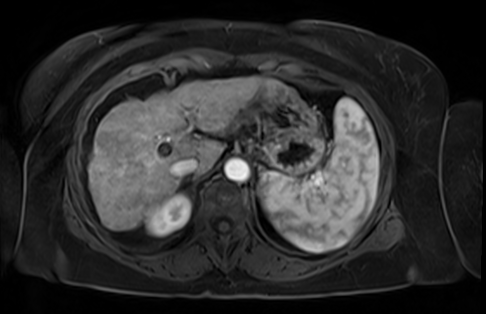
MRI abdomen, liver protocol, axial slice.
T1 fat-sat after contrast, arterial phase.
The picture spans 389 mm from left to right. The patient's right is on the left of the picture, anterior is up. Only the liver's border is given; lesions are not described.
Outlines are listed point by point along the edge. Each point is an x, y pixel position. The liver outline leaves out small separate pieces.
Liver outline: 252,78 261,79 260,83 250,98 237,110 227,129 222,132 213,132 205,130 202,126 195,126 190,130 190,134 195,139 203,139 222,144 222,150 216,160 198,174 197,171 200,167 200,158 197,155 181,157 173,160 168,165 168,172 172,178 179,179 178,185 154,212 144,216 135,225 129,228 117,229 106,224 103,220 92,187 92,164 96,157 96,135 106,117 113,110 128,101 133,101 140,105 146,105 158,94 171,94 191,84 247,80.